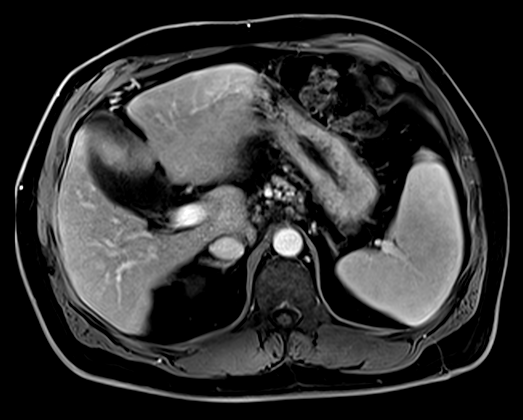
MRI of the liver, axial image.
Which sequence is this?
Fat-suppressed T1, portal venous phase.
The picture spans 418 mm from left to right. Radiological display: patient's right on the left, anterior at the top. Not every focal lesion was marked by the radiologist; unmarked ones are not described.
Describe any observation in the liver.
A 21 mm nodule in segment VI is seen. It does not wash out in the portal venous phase and has no enhancing capsule. This slice passes off its center. A 32 mm segment IV mass is seen. It remains hyperintense to the liver in the portal venous phase without washout.
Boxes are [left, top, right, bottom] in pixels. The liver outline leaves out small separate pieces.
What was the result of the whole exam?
Whole exam. The nodule in segment VI: LR-3, presumed dysplastic nodule. The mass in segment IV: LR-5, HCC by imaging.
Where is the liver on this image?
Bounding box of the liver: [58, 66, 256, 331].